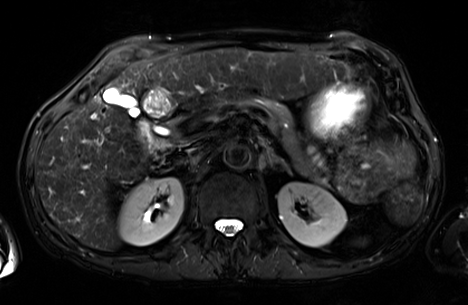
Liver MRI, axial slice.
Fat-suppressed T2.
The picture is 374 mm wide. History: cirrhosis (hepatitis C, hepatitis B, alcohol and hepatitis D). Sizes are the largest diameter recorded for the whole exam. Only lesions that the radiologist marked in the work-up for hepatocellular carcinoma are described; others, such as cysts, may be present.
FINDINGS: 26 mm segment 3 observation. It is brighter than the liver on T2.